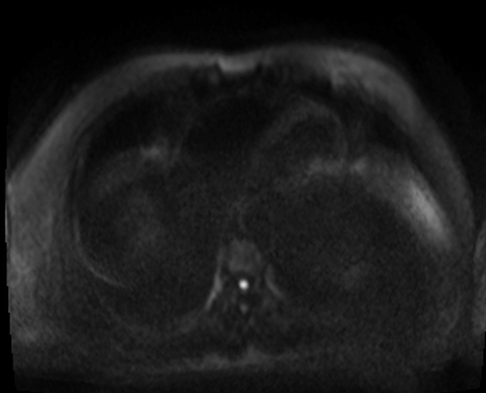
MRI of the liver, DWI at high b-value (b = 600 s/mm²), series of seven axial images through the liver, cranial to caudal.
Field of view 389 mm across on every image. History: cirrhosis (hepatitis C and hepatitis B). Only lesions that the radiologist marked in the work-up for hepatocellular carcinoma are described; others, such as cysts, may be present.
(1/7)
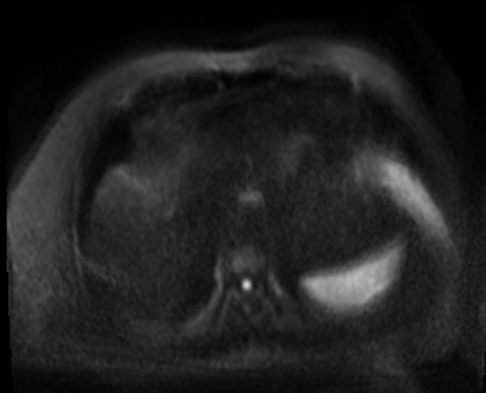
(2/7)
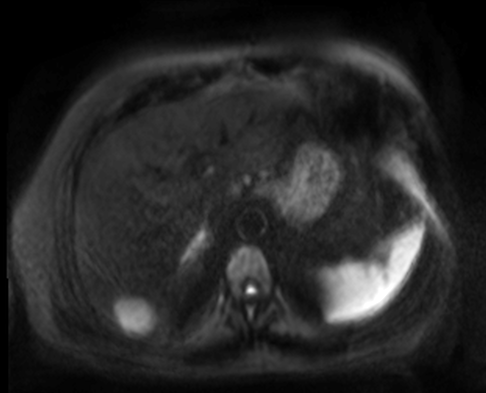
(3/7) A 50 mm mass in segments 6 and 7 is markedly hyperintense on high b-value diffusion. A 14 mm segment 1 nodule is hyperintense on high b-value diffusion.
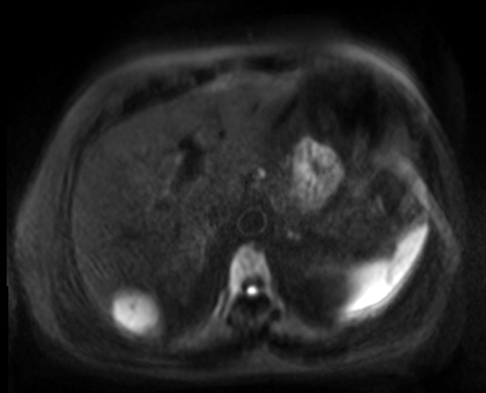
(4/7) The mass in segments 6 and 7 is seen again.
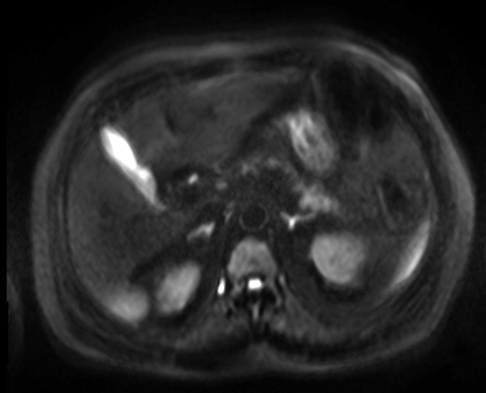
(5/7) The mass in segments 6 and 7 is seen again.
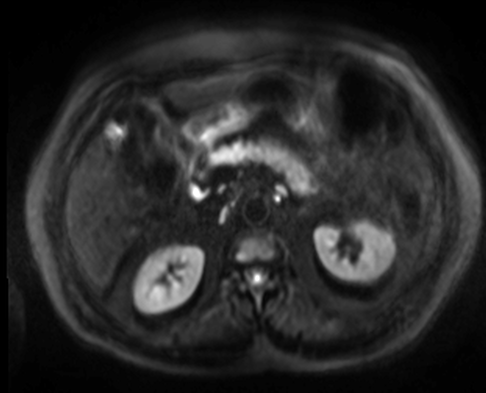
(6/7)
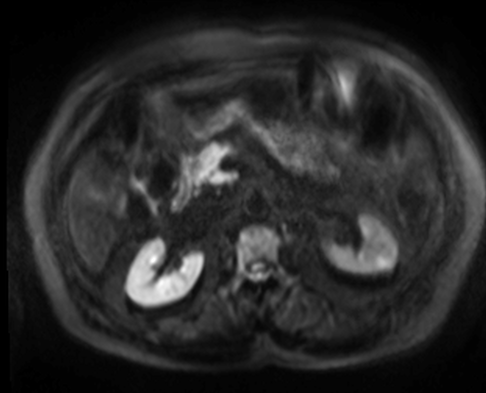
(7/7)
Summary: Marked on the whole exam (two): 50 mm mass in segments 6 and 7, LR-5, HCC by imaging; 14 mm segment 1 nodule, LR-5, HCC by imaging. Recorded pattern: single tumor with satellite nodules; Barcelona criteria: beyond early stage. Background liver as recorded for the exam: mild cirrhotic distortion.